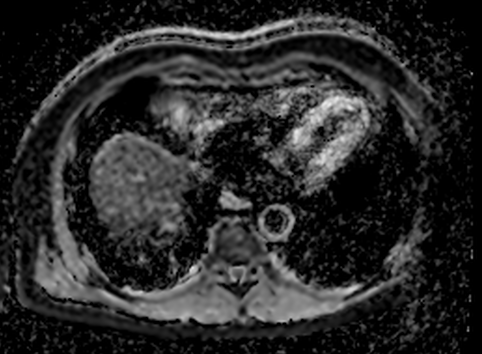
Liver MRI, apparent diffusion coefficient map, series of seven axial images through the liver, cranial to caudal.
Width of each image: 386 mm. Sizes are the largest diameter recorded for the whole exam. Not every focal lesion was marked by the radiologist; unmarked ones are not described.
1.
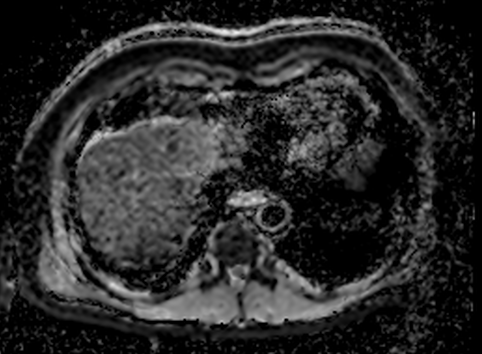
2. A 12 mm lesion in segment 4 is dark on the ADC map.
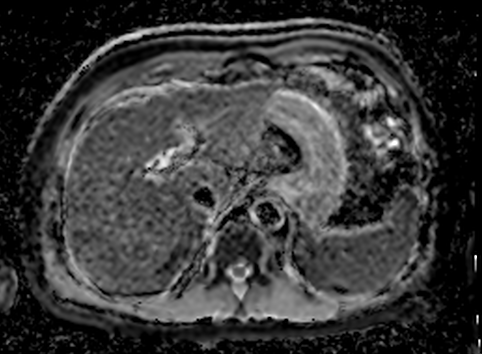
3.
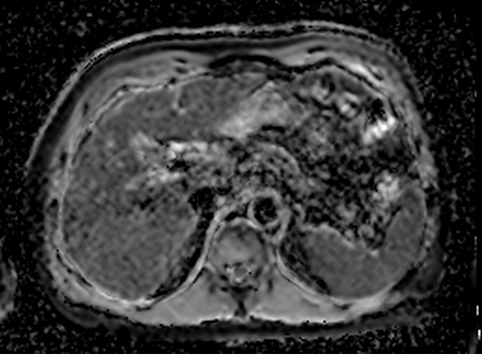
4. A lesion of 10 mm in segment 3 can be seen on the ADC map.
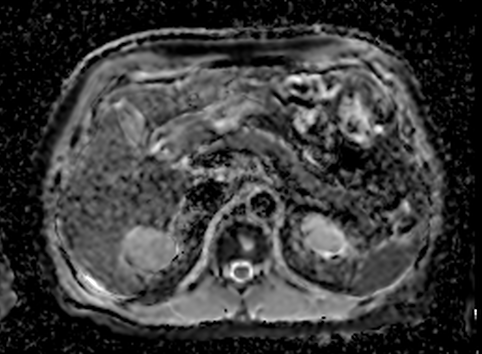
5.
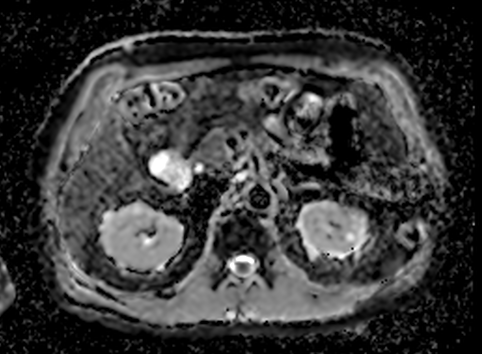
6.
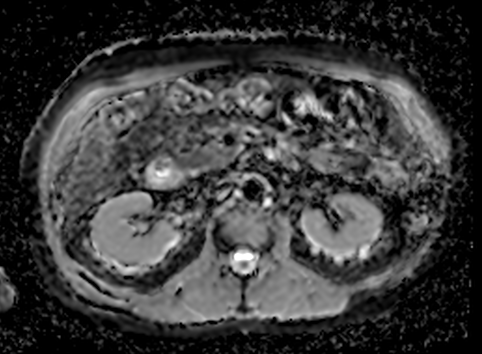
7.
Description: The 9 mm segment 8 lesion has no correlate on the ADC map.
Conclusion: Three lesions marked on this exam: lesion of 9 mm in segment 8, LR-3, presumed dysplastic nodule; lesion of 12 mm in segment 4, LR-5, HCC by imaging; 10 mm lesion in segment 3, LR-5, HCC by imaging. Recorded pattern: multiple tumors; Barcelona criteria: early stage. Known cirrhosis. The radiologist recorded extensive cirrhotic distortion, a nodular contour and varices as a sign of portal hypertension.